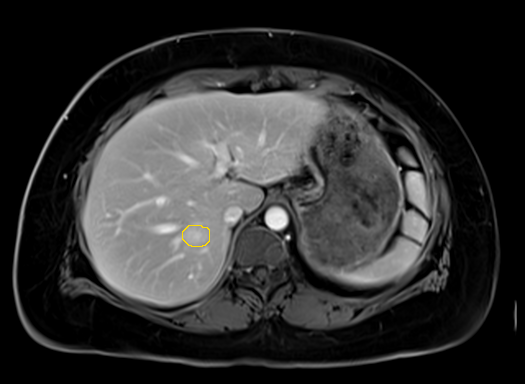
Hepatic MRI, transverse image.
Delayed phase T1 with fat suppression.
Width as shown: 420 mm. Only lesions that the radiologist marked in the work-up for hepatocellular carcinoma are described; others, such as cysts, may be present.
Description: This image shows a lesion of 2.1 cm in segment VII. It is brighter than the liver in the delayed phase and has no enhancing capsule. The radiologist also recorded washout in the delayed phase, which is hard to see on this image.
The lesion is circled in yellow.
Conclusion: With all sequences, the radiologist's category is LI-RADS category LR-5 (definitely HCC). Biopsy showed well differentiated hepatocellular carcinoma.